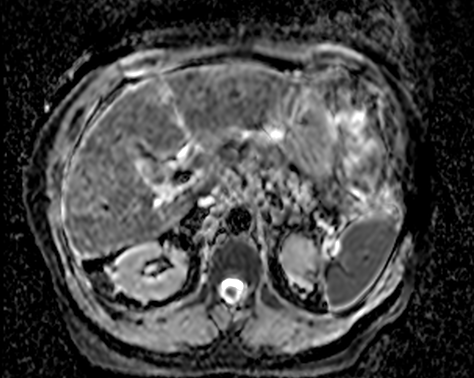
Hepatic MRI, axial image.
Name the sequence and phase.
Apparent diffusion coefficient map.
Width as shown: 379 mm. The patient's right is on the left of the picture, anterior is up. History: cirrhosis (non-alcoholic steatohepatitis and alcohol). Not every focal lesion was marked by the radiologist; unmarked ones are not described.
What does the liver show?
A mass of 63 mm in segments 5, 6, 7 and 8 is seen. It is visible on the ADC map. This slice passes off its center.
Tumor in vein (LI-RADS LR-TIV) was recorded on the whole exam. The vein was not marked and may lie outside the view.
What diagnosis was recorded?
Biopsy showed hepatocellular carcinoma.